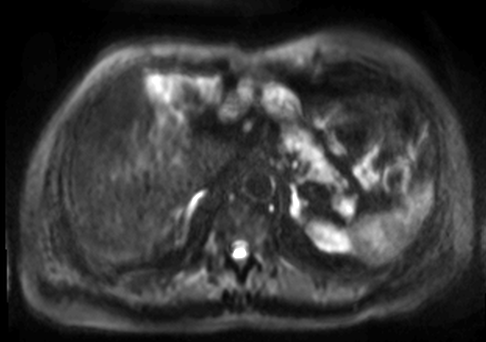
MRI of the liver, axial slice.
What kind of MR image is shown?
Diffusion-weighted, high b-value (b = 600 s/mm²).
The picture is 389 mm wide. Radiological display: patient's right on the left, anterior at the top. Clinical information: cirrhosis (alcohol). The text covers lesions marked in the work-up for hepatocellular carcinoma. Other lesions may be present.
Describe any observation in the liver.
No hepatocellular carcinoma was diagnosed in this patient.